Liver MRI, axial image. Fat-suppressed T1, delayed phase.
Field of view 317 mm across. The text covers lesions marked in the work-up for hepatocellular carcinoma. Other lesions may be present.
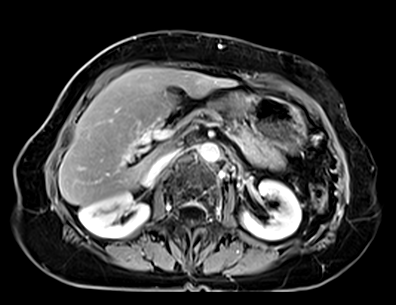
- Findings: 32 mm observation in the liver. It is visible in the delayed phase. It is cut away from its widest part here.
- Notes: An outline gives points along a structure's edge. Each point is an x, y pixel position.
- Position: Outline of the observation: (231, 95) (242, 95) (245, 99) (244, 110) (239, 113) (232, 113) (226, 109) (225, 102).
- Impression: Reading of the full exam: LR-5 (definitely HCC). Biopsy showed moderately differentiated hepatocellular carcinoma.